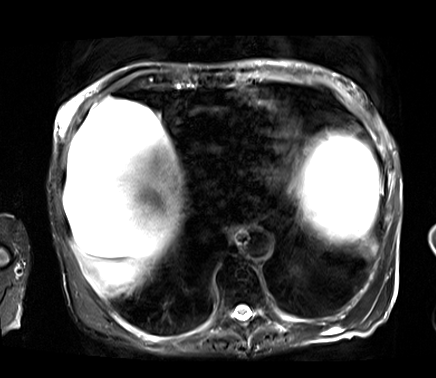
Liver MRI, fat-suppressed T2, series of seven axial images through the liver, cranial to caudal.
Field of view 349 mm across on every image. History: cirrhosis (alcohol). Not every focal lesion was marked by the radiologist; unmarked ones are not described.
Image 1 of 7
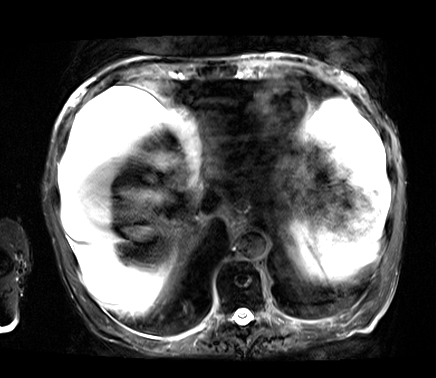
Image 2 of 7
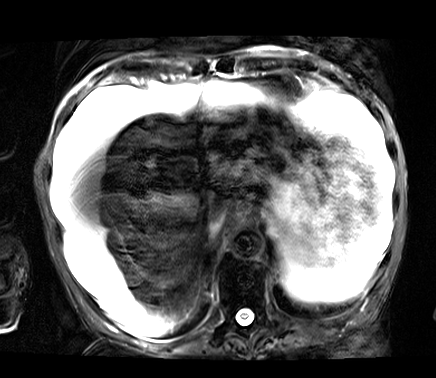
Image 3 of 7
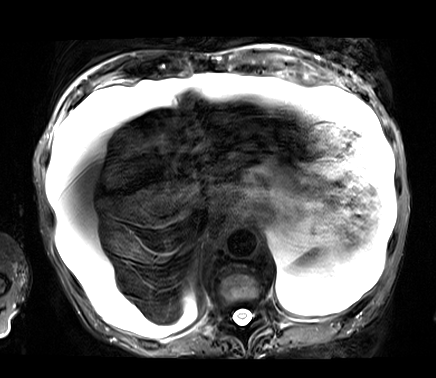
Image 4 of 7
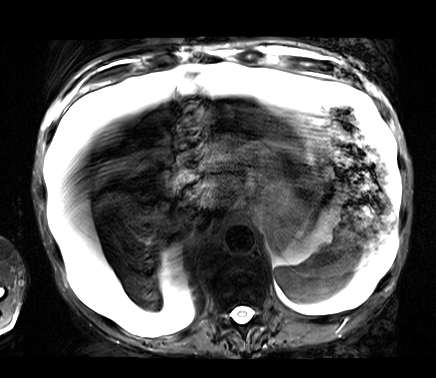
Image 5 of 7
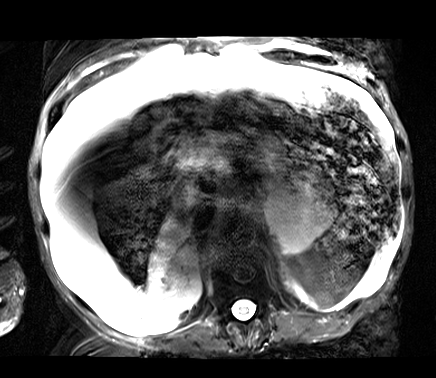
Image 6 of 7
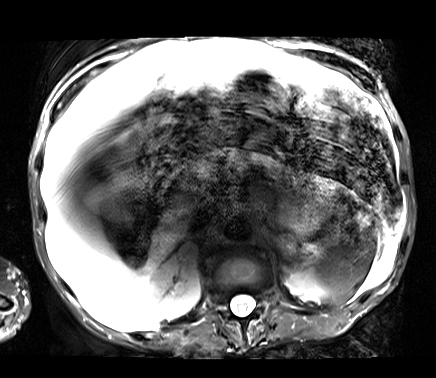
Image 7 of 7
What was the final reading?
No hepatocellular carcinoma was diagnosed in this patient.